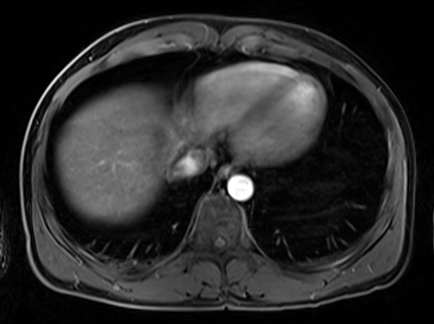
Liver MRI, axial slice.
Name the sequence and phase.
T1 fat-sat after contrast, arterial phase.
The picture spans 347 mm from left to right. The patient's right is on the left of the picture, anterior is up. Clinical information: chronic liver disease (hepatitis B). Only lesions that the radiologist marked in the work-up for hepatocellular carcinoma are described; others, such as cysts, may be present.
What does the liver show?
No HCC was found on this exam.
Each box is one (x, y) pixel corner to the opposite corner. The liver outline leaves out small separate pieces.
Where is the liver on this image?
The liver lies within (57, 86) to (196, 222).